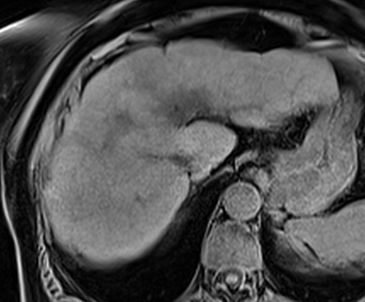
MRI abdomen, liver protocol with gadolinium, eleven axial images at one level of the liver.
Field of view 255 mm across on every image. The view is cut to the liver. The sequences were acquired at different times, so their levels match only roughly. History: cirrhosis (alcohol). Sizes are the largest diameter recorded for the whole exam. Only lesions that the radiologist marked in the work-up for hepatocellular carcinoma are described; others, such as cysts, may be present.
Image 1 of 11: Unenhanced T1 fat-sat.
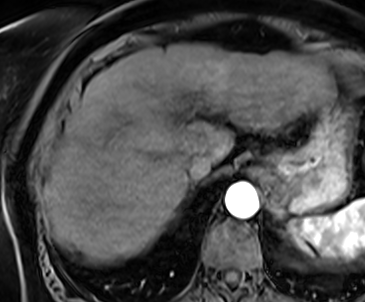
Image 2 of 11: Arterial phase, first of three in one breath-hold.
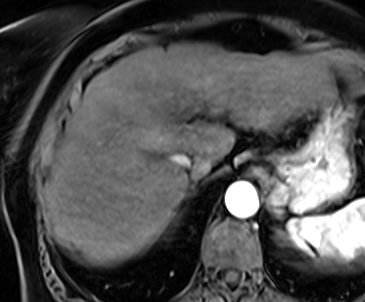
Image 3 of 11: Second of three arterial acquisitions.
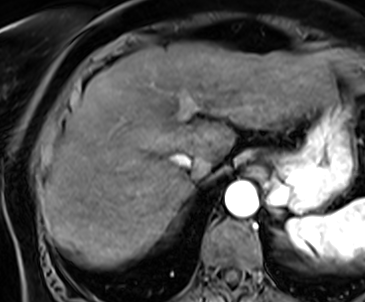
Image 4 of 11: Arterial phase, third of three in one breath-hold.
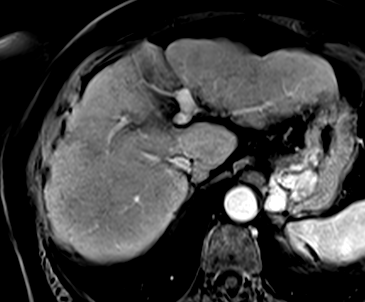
Image 5 of 11: T1 fat-sat after contrast, portal venous phase.
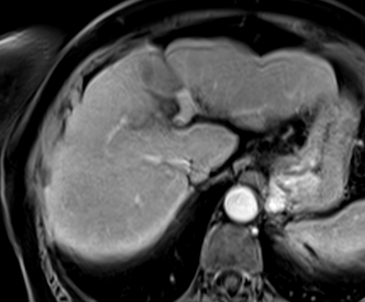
Image 6 of 11: Delayed phase T1 with fat suppression.
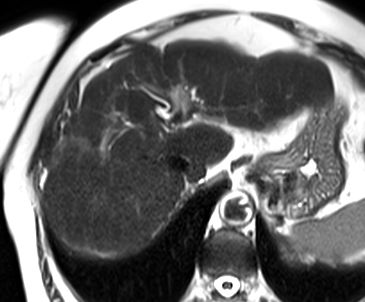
Image 7 of 11: T2 HASTE.
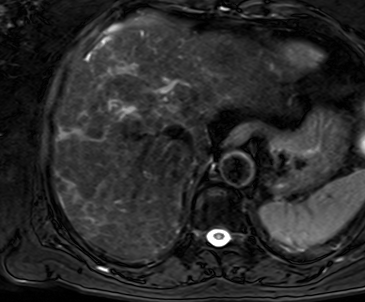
Image 8 of 11: T2 with fat suppression.
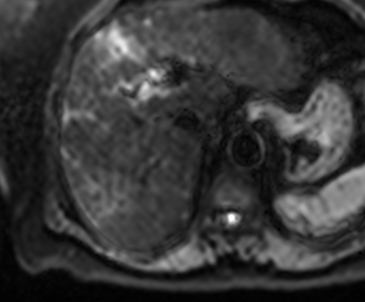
Image 9 of 11: DWI at low b-value (b = 50).
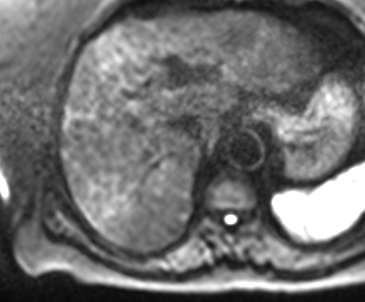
Image 10 of 11: DWI at high b-value (b = 800 s/mm²).
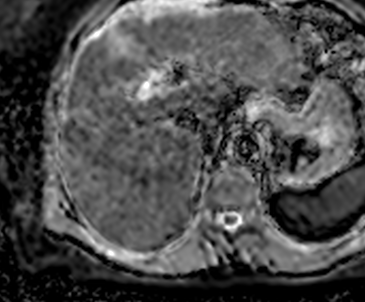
Image 11 of 11: Apparent diffusion coefficient map.
Summary: No hepatocellular carcinoma was diagnosed in this patient.